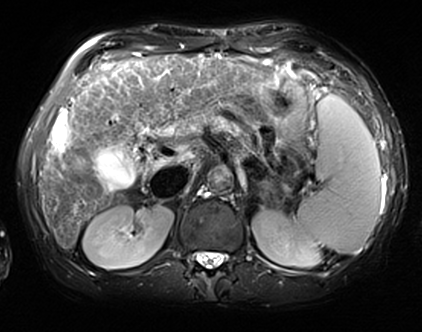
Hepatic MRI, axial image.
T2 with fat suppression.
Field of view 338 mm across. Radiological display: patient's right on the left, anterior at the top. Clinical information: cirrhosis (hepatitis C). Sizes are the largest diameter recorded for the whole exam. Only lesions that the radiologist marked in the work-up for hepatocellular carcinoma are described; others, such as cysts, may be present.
Reading: 29 mm lesion in segment 5. It is slightly brighter than the liver on T2.
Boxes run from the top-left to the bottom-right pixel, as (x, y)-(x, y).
Bounding box of the lesion: (68, 142)-(94, 174).
Summary: On the whole exam it was read as LR-5 (definitely HCC). Biopsy: well differentiated hepatocellular carcinoma.